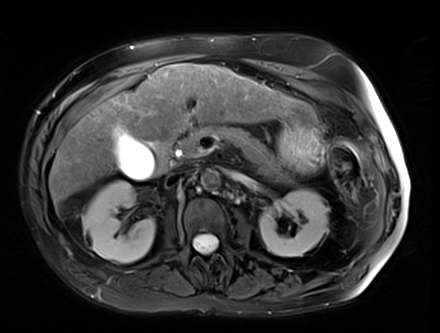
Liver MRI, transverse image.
T2 fat-sat.
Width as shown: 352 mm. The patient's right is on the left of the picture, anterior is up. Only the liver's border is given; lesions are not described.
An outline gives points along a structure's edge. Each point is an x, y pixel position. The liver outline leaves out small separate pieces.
Liver outline: (172, 64) (183, 64) (185, 66) (213, 66) (225, 69) (284, 98) (292, 99) (304, 104) (315, 114) (316, 121) (306, 114) (298, 111) (278, 112) (269, 117) (255, 118) (253, 120) (200, 120) (195, 116) (198, 101) (194, 97) (189, 97) (185, 100) (185, 123) (177, 132) (164, 140) (148, 140) (141, 138) (128, 130) (123, 123) (117, 121) (112, 130) (112, 142) (114, 144) (117, 168) (108, 175) (89, 182) (84, 187) (72, 193) (65, 194) (55, 200) (52, 195) (51, 187) (52, 168) (64, 141) (74, 127) (86, 118) (89, 113) (100, 107) (105, 102) (115, 98) (121, 93) (135, 92) (154, 72).